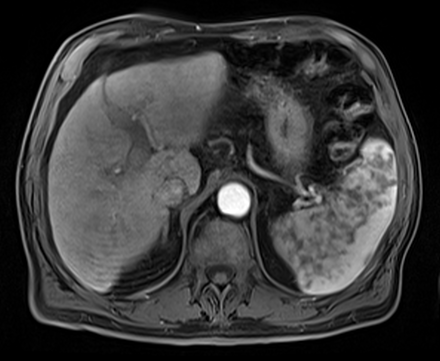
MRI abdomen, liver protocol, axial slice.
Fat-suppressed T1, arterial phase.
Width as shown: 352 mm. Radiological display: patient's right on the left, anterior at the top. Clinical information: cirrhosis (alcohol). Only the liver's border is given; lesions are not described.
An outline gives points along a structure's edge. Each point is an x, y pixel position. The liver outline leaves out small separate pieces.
The outline of the liver runs through 201,59 220,59 221,67 215,85 209,90 203,101 194,138 182,144 167,142 152,145 144,151 147,155 166,155 176,151 184,151 195,164 199,179 193,190 190,190 188,179 179,172 170,171 157,181 150,196 150,203 163,210 163,217 154,235 135,254 120,258 107,282 104,285 97,286 74,267 64,253 57,233 53,199 53,153 62,124 75,104 100,79 101,98 108,110 109,80 114,75 134,69 145,69 178,62 193,62.